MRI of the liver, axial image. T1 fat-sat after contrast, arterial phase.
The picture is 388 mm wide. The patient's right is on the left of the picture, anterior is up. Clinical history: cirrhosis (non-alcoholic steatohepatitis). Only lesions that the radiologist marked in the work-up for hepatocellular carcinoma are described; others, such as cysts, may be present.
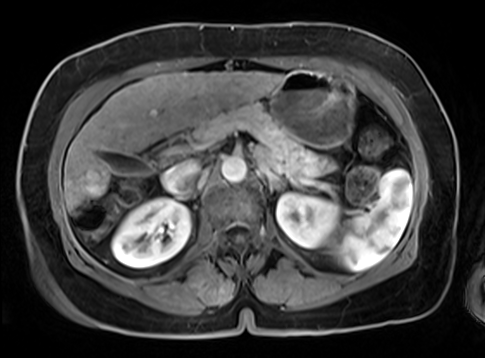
FINDINGS: 30 mm segment V lesion. It enhances more than the liver in the arterial phase.
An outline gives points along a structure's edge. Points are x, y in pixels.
Outline of the lesion: 91,166 104,167 108,172 108,181 105,191 95,199 88,195 84,190 84,179 88,168.
Impression: With all sequences, the radiologist's category is LI-RADS category LR-5 (definitely HCC). Biopsy showed well differentiated hepatocellular carcinoma.